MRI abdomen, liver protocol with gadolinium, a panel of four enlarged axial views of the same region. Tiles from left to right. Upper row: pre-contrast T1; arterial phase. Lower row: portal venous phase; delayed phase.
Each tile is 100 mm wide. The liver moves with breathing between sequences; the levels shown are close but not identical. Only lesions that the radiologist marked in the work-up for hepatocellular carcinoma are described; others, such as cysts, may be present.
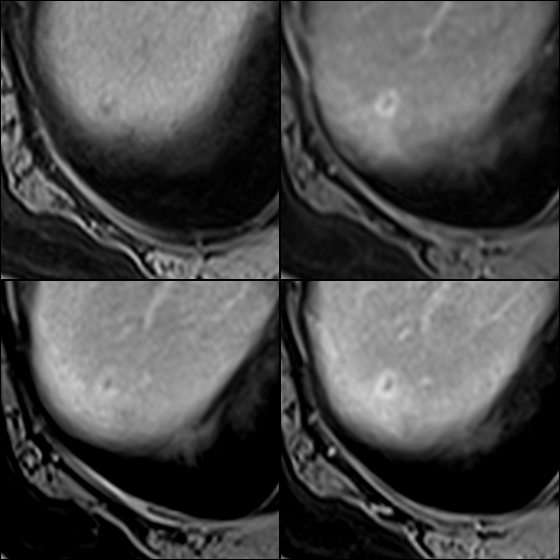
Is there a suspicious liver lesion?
A lesion of 1.2 cm in segment VII is seen. It is darker than the liver on pre-contrast T1. It enhances more than the liver in the arterial phase. It does not wash out in the portal venous phase and is bordered by an enhancing capsule. It stays brighter than the liver in the delayed phase (no washout).
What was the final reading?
1.2 cm segment VII lesion. Major features: arterial phase hyperenhancement and an enhancing capsule. LI-RADS category LR-4 (probably HCC). Recorded as a presumed dysplastic nodule; not diagnosed as HCC.